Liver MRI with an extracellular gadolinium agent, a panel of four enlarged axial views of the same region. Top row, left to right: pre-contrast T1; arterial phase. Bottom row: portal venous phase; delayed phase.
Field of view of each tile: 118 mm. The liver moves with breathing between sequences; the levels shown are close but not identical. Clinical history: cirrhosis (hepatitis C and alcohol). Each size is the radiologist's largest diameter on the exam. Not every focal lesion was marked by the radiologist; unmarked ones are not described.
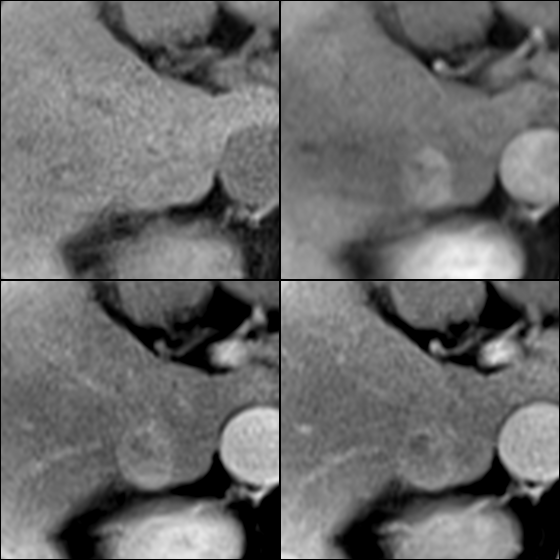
FINDINGS: This image shows a 32 mm mass in segment 6. It shows arterial phase hyperenhancement. It stays brighter than the liver in the portal venous phase (no washout) and has a non-enhancing capsule. It has nearly the same signal as the liver in the delayed phase and is bordered by an enhancing capsule. It has no correlate on pre-contrast T1. The radiologist also recorded washout in the delayed phase, which is at most subtle on these views.
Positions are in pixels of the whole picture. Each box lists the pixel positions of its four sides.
Position of the mass on the delayed phase tile: left=397, top=424, right=453, bottom=489.
Impression: 32 mm mass in segment 6. Major LI-RADS features recorded: arterial phase hyperenhancement, washout and an enhancing capsule. LR-5 (definitely HCC). HCC by imaging criteria.